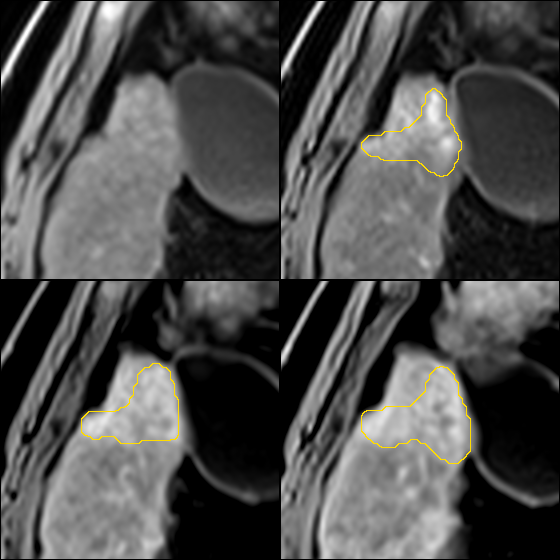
Liver MRI with gadolinium, four enlarged views of one part of the liver in one picture.
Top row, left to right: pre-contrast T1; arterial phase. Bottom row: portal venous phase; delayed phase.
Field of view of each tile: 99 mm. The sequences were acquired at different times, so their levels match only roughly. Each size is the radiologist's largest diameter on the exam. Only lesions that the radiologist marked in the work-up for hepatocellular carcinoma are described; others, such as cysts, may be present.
Findings: This image shows a 48 mm mass in segment V. It shows arterial phase hyperenhancement. It is brighter than the liver in the portal venous phase and is bordered by an enhancing capsule. It is brighter than the liver in the delayed phase. It is not visible on pre-contrast T1. The radiologist also recorded washout, which is hard to see on these views.
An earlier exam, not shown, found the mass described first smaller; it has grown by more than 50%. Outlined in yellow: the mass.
IMPRESSION: Mass of 48 mm in segment V. Major features: arterial phase hyperenhancement, washout, an enhancing capsule and threshold growth. LR-5 (definitely HCC). Biopsy: well differentiated hepatocellular carcinoma.